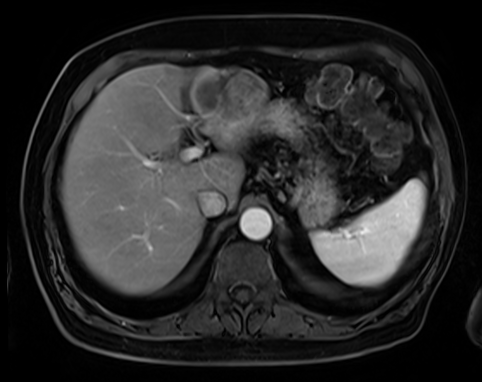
Liver MRI, transverse image.
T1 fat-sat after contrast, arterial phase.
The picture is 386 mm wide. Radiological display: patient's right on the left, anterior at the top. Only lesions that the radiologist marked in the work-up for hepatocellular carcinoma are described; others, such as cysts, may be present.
{"findings": "There is a mass of 6.2 cm in segments II and III. It is darker than the liver in the arterial phase. Arterial phase hyperenhancement was recorded for this lesion but is not obvious on this image."}